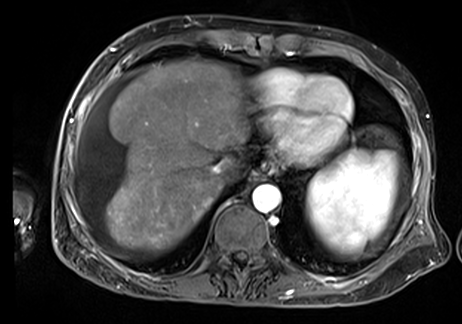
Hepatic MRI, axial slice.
Fat-suppressed T1, arterial phase.
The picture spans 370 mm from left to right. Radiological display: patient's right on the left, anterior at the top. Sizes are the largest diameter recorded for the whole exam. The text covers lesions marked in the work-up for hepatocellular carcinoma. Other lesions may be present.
Conclusion: This patient had no HCC. The liver is cirrhotic.